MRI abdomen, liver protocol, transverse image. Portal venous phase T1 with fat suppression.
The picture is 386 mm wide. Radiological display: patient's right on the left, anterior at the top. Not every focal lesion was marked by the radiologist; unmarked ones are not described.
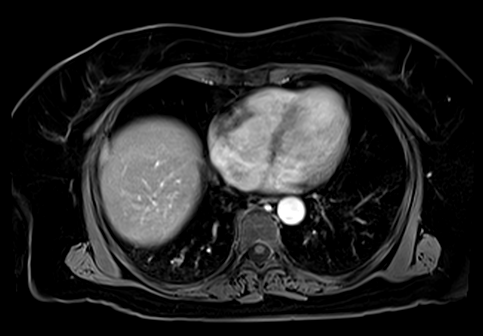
No hepatocellular carcinoma was diagnosed in this patient. Chronic liver disease without cirrhosis.
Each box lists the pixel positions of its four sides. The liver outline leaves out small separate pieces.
Bounding box of the liver: left=102, top=121, right=200, bottom=242.